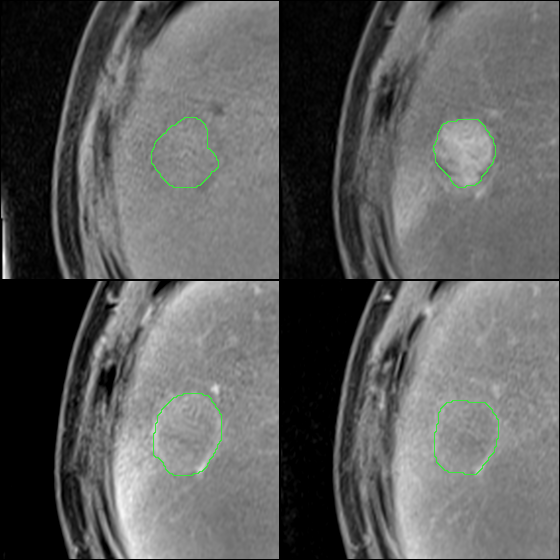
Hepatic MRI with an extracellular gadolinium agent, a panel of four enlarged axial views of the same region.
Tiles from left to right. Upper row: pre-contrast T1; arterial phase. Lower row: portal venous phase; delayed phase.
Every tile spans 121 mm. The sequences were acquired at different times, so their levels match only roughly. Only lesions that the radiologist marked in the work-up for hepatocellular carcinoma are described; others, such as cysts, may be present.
Description: An observation of 37 mm in segment 8 is seen. It is about isointense to the liver on pre-contrast T1. It is hyperenhancing in the arterial phase. It has nearly the same signal as the liver in the portal venous phase and has an enhancing capsule. It is partly darker than the liver in the delayed phase (subtle washout).
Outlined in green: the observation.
Conclusion: 37 mm observation in segment 8. Major LI-RADS features recorded: arterial phase hyperenhancement, washout and an enhancing capsule. LR-5, definitely HCC. Tissue diagnosis: moderately differentiated HCC.